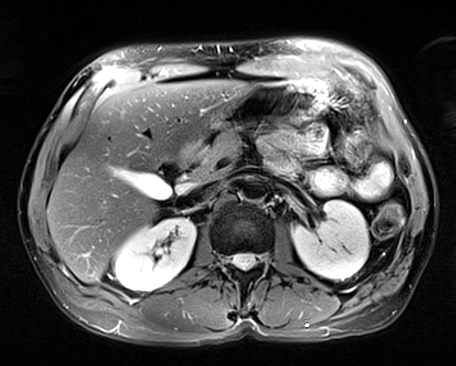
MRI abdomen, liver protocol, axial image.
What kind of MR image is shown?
T2 with fat suppression.
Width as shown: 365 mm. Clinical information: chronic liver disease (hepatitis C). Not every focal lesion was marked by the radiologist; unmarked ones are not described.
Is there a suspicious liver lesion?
No hepatocellular carcinoma was diagnosed in this patient.
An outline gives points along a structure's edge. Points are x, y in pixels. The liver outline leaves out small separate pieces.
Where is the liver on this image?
The outline of the liver runs through 192,81 236,81 238,83 249,83 250,85 209,127 181,141 177,146 175,158 171,161 161,159 154,170 134,169 118,165 114,162 105,166 105,171 113,179 126,183 151,202 153,204 153,214 148,222 132,229 121,238 102,268 102,272 99,277 95,281 85,280 67,263 50,223 50,200 52,198 56,182 67,159 80,143 93,116 107,101 135,90 170,86 172,84 185,84.